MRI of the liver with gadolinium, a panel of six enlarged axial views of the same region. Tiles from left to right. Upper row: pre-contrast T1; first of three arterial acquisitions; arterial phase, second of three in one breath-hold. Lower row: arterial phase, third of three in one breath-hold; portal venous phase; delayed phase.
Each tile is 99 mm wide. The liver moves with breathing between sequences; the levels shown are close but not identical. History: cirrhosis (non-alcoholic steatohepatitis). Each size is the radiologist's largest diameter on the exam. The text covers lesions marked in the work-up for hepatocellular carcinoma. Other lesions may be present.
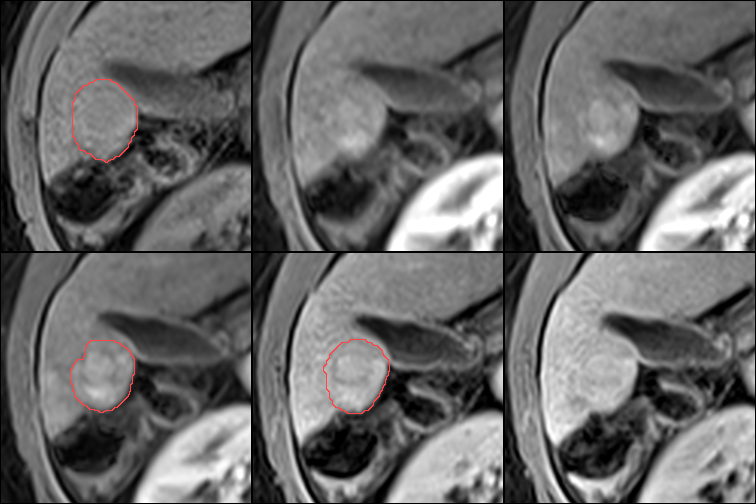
- Findings: This image shows a 30 mm segment V mass. It has nearly the same signal as the liver on pre-contrast T1. It enhances more than the liver in the arterial phase. It does not wash out in the portal venous phase.
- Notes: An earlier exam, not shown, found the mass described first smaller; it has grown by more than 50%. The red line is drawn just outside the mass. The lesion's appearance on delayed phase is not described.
- Impression: 30 mm mass in segment V. Major LI-RADS features recorded: arterial phase hyperenhancement, an enhancing capsule and threshold growth. LI-RADS LR-5. Biopsy showed well differentiated hepatocellular carcinoma.